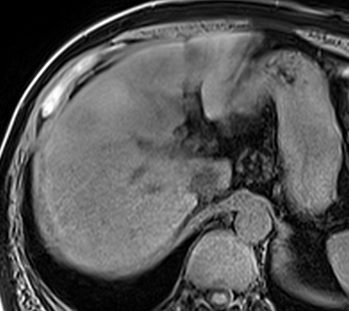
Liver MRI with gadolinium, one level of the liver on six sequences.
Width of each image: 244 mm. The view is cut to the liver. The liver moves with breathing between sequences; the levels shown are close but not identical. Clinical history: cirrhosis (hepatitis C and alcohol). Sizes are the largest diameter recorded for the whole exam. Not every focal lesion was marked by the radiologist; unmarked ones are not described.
Image 1: Fat-suppressed T1 before contrast. A 35 mm segment 8 lesion is about isointense to the liver on pre-contrast T1.
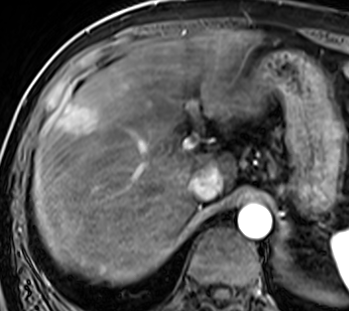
Image 2: Arterial phase T1 with fat suppression. The 35 mm lesion in segment 8 shows arterial phase hyperenhancement.
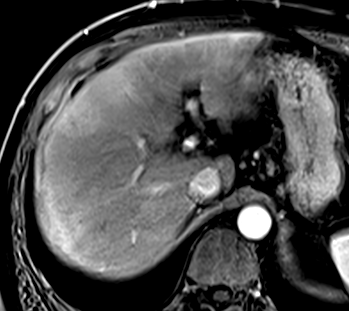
Image 3: Portal venous phase T1 with fat suppression. The 35 mm lesion in segment 8 is brighter than the liver in the portal venous phase and shows no capsule.
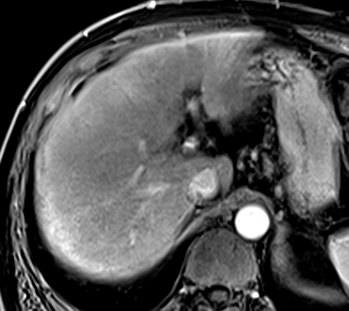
Image 4: T1 fat-sat after contrast, delayed phase. The 35 mm lesion in segment 8 is brighter than the liver in the delayed phase.
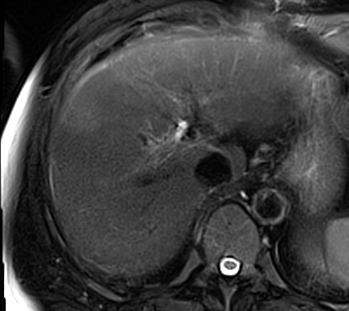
Image 5: Fat-suppressed T2. The 35 mm lesion in segment 8 is mildly hyperintense on T2.
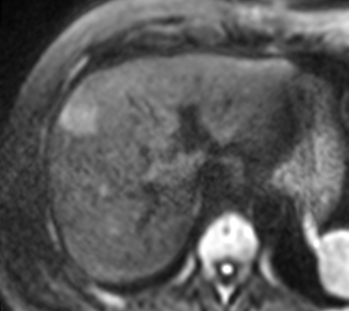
Image 6: DWI at high b-value (b = 800 s/mm²). The 35 mm lesion in segment 8 is hyperintense on high b-value diffusion.
Description: Washout was recorded for this lesion but is not obvious on these images.
IMPRESSION: Lesion of 35 mm in segment 8. Also recorded: fat in the lesion. LI-RADS category LR-5 (definitely HCC). Biopsy: well differentiated hepatocellular carcinoma. Also in view: a lesion of 9 mm in segment 8 (LR-4, presumed dysplastic nodule).